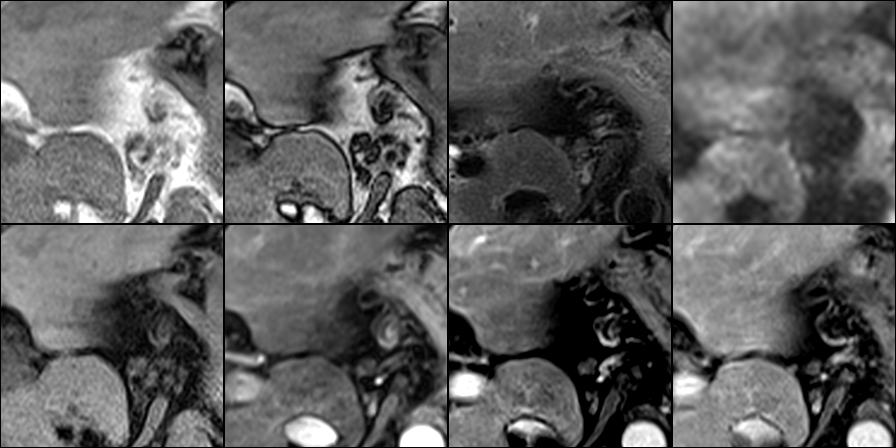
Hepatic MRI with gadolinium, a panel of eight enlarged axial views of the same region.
Top row, left to right: in-phase T1; opposed-phase T1; fat-suppressed T2; high-b DWI. Bottom row: pre-contrast T1; arterial phase; portal venous phase; delayed phase.
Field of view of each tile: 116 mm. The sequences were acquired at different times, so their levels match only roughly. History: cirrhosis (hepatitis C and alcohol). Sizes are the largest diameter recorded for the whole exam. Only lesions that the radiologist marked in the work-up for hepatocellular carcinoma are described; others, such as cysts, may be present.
{"impression": "No hepatocellular carcinoma was diagnosed in this patient."}